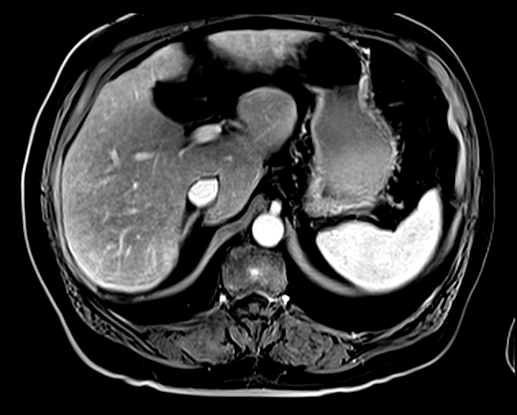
MRI of the liver, transverse image.
Fat-suppressed T1, portal venous phase.
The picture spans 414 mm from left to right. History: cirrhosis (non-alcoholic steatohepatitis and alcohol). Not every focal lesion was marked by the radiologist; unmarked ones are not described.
A 1.2 cm segment III lesion is seen. It is about isointense to the liver in the portal venous phase and shows no capsule. Washout in the portal venous phase was recorded for this lesion and is subtle at most on this image.
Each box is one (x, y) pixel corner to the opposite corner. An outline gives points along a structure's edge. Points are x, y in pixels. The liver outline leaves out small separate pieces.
The lesion lies within (274, 39) to (283, 55). On the whole exam it was read as LI-RADS category LR-5 (definitely HCC). HCC by imaging criteria.
The outline of the liver runs through 166,48 183,53 186,71 176,78 163,76 155,79 150,86 150,104 166,121 183,130 180,147 184,151 204,144 222,143 237,136 243,130 238,117 240,103 249,93 257,90 276,89 288,95 294,108 293,125 284,139 265,156 247,199 231,216 207,222 210,210 220,197 220,173 202,173 194,178 183,197 178,253 173,266 153,283 117,288 98,279 77,258 67,228 64,169 76,139 84,130 107,87. Another part of it: 223,33 312,33 314,35 306,40 302,40 298,44 293,61 268,73 261,73 260,71 247,68 235,61 225,58 217,48 207,41 207,36 211,37 216,34.